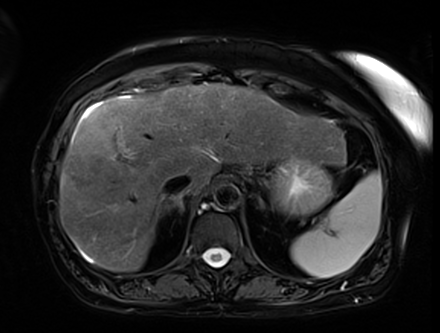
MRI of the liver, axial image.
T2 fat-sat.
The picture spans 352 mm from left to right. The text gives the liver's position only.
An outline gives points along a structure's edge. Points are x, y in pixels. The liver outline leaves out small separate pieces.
The liver's border passes through 191,86 225,86 252,90 263,95 290,113 303,118 326,122 337,128 342,136 344,162 317,159 310,156 286,156 284,158 232,161 230,159 221,159 205,150 202,150 202,153 219,165 219,170 211,175 205,184 199,187 192,183 192,177 186,173 171,176 166,180 159,192 165,197 172,199 173,202 164,208 158,215 155,232 153,234 152,246 144,261 135,269 110,268 97,263 89,257 89,255 71,236 61,209 61,190 63,188 63,179 66,174 67,162 78,130 93,112 113,101 150,101 161,98 170,90.